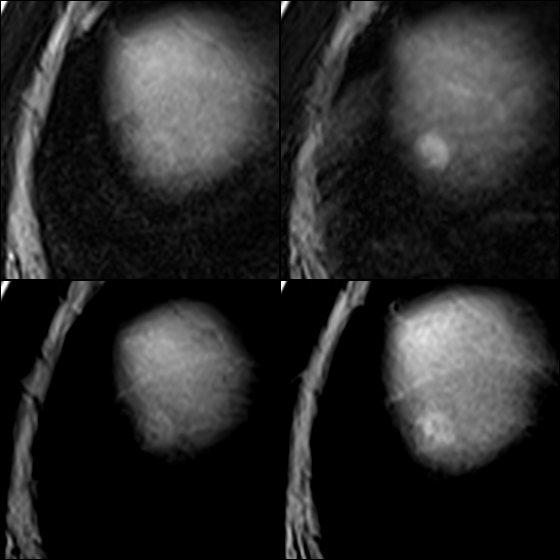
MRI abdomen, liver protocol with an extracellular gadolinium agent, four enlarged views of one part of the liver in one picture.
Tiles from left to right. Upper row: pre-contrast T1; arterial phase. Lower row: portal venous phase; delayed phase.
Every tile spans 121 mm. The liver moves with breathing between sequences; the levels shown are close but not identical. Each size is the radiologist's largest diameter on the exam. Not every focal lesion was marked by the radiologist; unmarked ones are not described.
- Findings: There is a 19 mm nodule in segment 8. It shows arterial phase hyperenhancement. It is darker than the liver in the portal venous phase (washout) and shows no capsule. It is brighter than the liver in the delayed phase. It has no correlate on pre-contrast T1.
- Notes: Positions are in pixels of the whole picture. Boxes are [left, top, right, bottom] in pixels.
- Position: On the arterial phase tile, the nodule lies within [423, 138, 446, 163].
- Impression: 19 mm nodule in segment 8. LI-RADS LR-4. The major features alone would give LR-5; the radiologist chose one step lower. Recorded as a presumed dysplastic nodule; not diagnosed as HCC.